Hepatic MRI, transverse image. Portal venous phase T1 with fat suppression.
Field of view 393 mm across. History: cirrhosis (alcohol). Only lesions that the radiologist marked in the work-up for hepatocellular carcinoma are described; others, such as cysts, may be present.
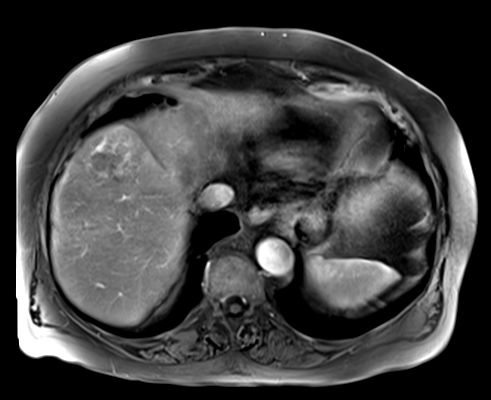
There is a 5.7 cm segment 8 observation. It has nearly the same signal as the liver in the portal venous phase. An enhancing capsule in the portal venous phase was recorded for this lesion. Washout in the portal venous phase was recorded for this lesion and is subtle at most on this image.
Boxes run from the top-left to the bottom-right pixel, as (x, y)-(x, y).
The observation lies within (86, 126)-(138, 178). With all sequences, the radiologist's category is LR-5, definitely HCC. HCC by imaging criteria.